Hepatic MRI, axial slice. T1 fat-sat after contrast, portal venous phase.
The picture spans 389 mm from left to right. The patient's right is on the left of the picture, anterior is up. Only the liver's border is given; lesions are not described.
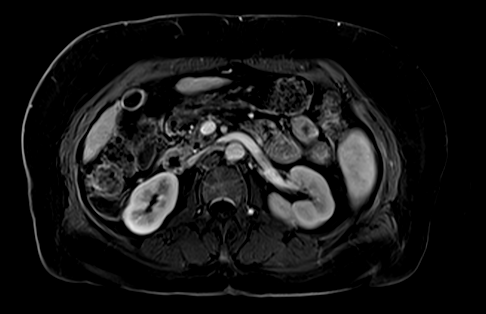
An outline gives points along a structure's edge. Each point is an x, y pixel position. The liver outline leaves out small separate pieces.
The outline of the liver runs through 117,102 119,104 117,106 116,113 113,116 113,122 107,138 100,145 97,152 90,159 84,161 87,138 102,116. A separate part of the liver in this plane: 212,77 225,78 228,81 222,85 211,86 196,92 185,92 178,88 178,84 184,78.